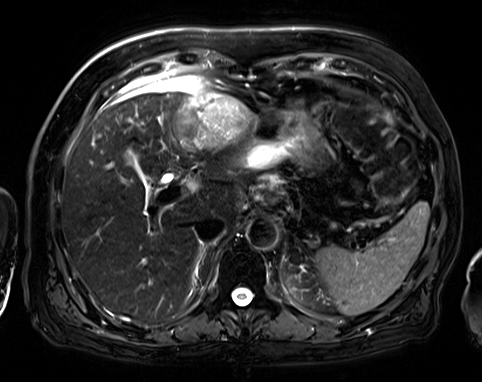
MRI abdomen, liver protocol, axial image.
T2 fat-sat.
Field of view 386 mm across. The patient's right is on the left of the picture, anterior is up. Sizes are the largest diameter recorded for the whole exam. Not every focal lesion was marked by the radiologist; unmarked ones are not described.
This image shows a 6.2 cm observation in segments 2 and 3. It is brighter than the liver on T2.